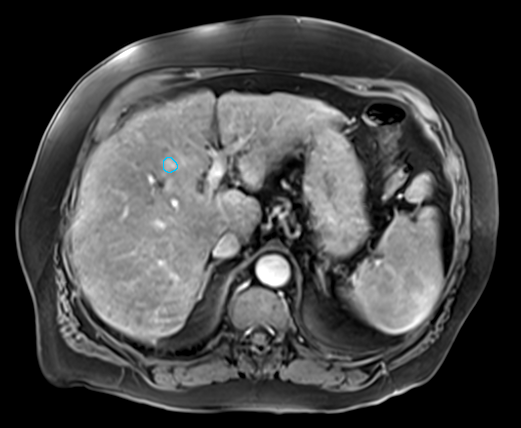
MRI of the liver, transverse image.
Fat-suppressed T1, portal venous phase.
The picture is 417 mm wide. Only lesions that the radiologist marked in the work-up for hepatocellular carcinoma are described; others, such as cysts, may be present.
Reading: A 15 mm observation in segment 4 is seen. It remains hyperintense to the liver in the portal venous phase without washout and has no enhancing capsule. It is cut away from its widest part here.
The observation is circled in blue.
Impression: With all sequences, the radiologist's category is LR-4, probably HCC. The radiologist's working diagnosis was a dysplastic nodule.